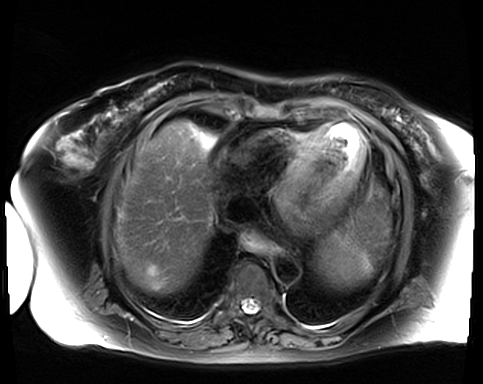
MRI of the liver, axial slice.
Fat-suppressed T2.
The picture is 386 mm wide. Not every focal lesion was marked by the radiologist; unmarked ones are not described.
There is a 1.2 cm segment VII observation. It is brighter than the liver on T2.
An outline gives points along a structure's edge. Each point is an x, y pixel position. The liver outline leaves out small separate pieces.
Reading of the full exam: LR-4 (probably HCC). Recorded as a presumed dysplastic nodule; not diagnosed as HCC.
Liver outline: 178,123 188,124 207,143 207,166 209,169 207,176 209,179 210,202 212,206 207,222 207,233 205,236 204,246 192,271 177,286 166,291 153,291 139,286 129,276 124,265 123,253 121,251 121,231 123,229 124,204 132,184 136,165 141,157 166,130. Another part of it: 367,199 382,211 387,224 387,237 385,239 383,250 371,245 359,233 356,227 357,225 353,216 353,211.